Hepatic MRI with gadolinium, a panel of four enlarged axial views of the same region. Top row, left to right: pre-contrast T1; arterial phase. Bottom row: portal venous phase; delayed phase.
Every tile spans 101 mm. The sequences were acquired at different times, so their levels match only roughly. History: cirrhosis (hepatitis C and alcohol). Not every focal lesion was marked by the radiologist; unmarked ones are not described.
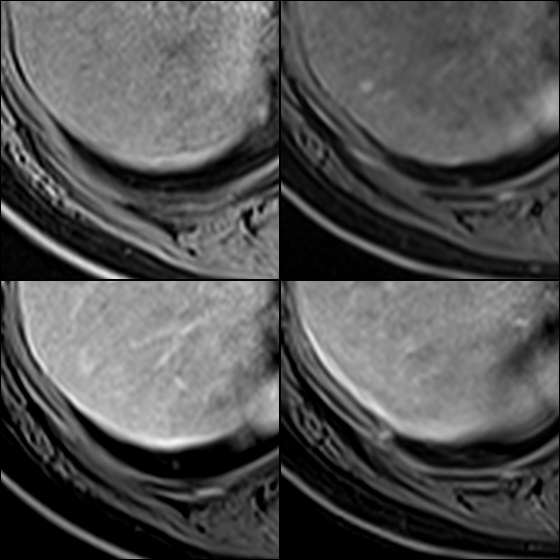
There is a 6 mm lesion in segment 6. It enhances more than the liver in the arterial phase. It stays brighter than the liver in the portal venous phase (no washout) and shows no capsule. It is not visible on pre-contrast T1 or in the delayed phase.
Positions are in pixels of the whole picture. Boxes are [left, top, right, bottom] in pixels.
On the arterial phase tile, the lesion lies within [360, 80, 374, 93]. LI-RADS category LR-4 (probably HCC). The major features alone give LR-3; ancillary features allow a step up to LR-4. Recorded as a presumed dysplastic nodule; not diagnosed as HCC.